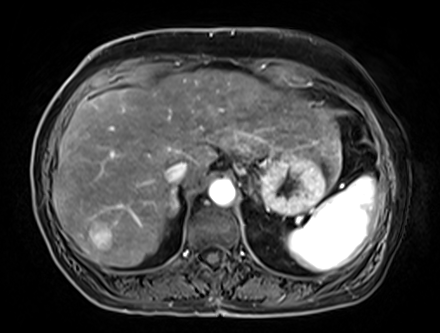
Hepatic MRI, axial slice.
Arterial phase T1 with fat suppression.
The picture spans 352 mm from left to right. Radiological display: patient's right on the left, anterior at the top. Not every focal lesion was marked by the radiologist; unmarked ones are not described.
This image shows a 3.0 cm segment VII observation. It is hyperenhancing in the arterial phase.
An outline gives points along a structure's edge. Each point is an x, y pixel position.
The outline of the observation runs through 95,221 107,223 107,227 111,233 109,247 106,250 99,250 89,234 89,231. On the whole exam it was read as LI-RADS category LR-5 (definitely HCC). HCC by imaging criteria.